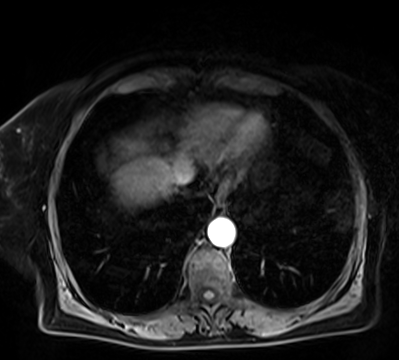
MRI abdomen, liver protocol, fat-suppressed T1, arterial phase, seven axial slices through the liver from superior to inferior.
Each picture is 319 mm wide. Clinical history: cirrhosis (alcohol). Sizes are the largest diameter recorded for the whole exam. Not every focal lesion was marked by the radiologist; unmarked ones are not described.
Image 1
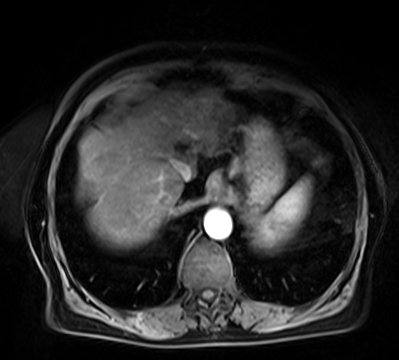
Image 2
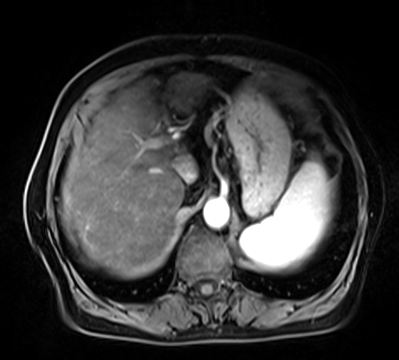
Image 3
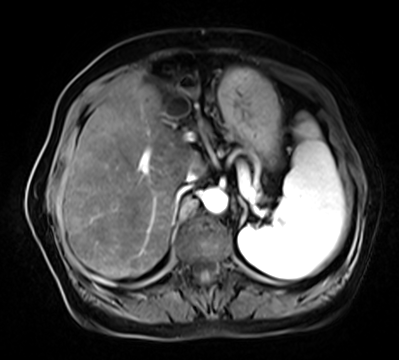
Image 4
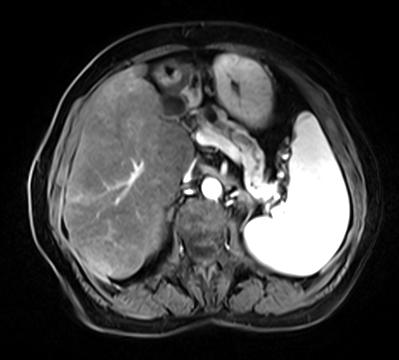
Image 5
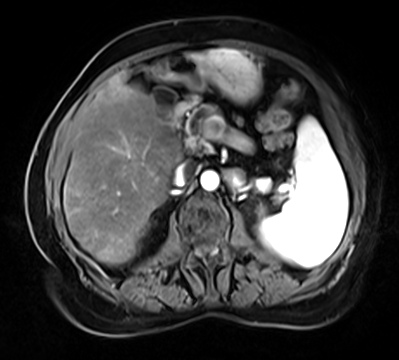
Image 6
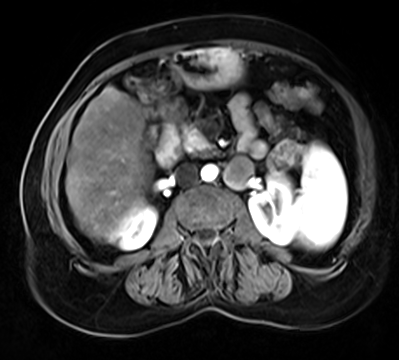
Image 7
{"impression": "This patient had no HCC."}